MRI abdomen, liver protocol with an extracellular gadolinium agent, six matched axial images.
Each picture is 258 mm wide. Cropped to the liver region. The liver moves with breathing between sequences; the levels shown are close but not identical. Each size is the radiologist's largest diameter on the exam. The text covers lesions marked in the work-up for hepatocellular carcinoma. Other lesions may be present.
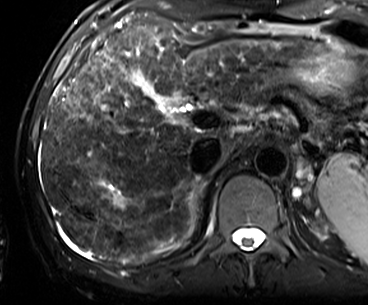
(1/6) T2 fat-sat.
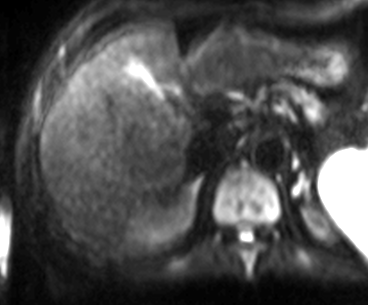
(2/6) Diffusion-weighted, high b-value (b = 600 s/mm²).
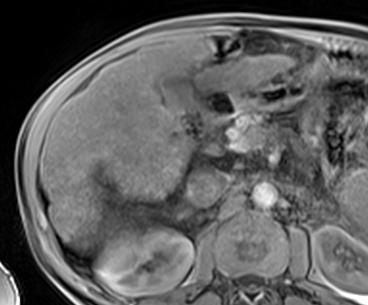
(3/6) Unenhanced T1 fat-sat.
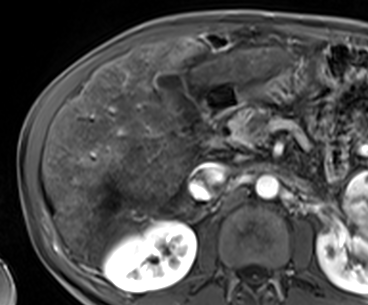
(4/6) Arterial phase T1 with fat suppression.
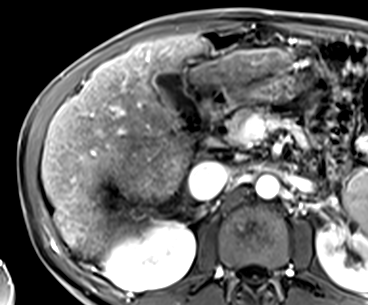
(5/6) Fat-suppressed T1, portal venous phase.
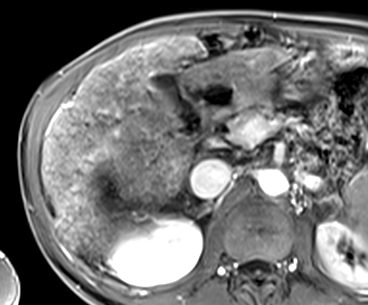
(6/6) Delayed phase T1 with fat suppression.
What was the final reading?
No HCC was found on this exam. The liver is cirrhotic.